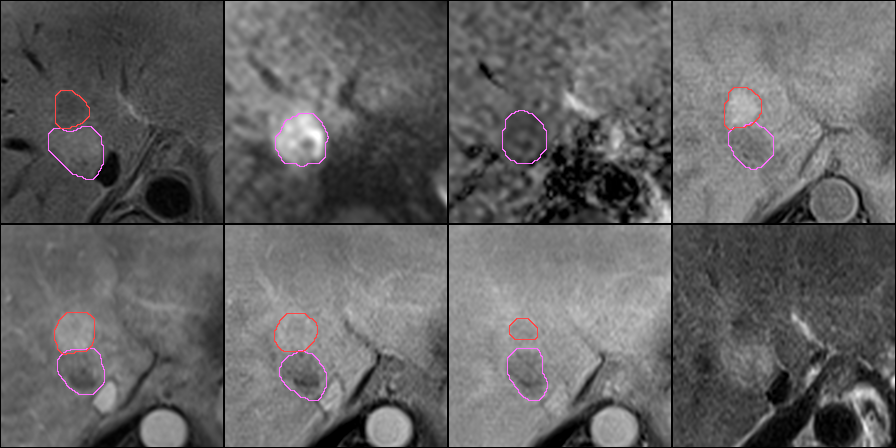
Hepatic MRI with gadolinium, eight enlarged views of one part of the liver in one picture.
Tiles from left to right. Upper row: fat-suppressed T2; high-b DWI; ADC map; pre-contrast T1. Lower row: arterial phase; portal venous phase; delayed phase; T2 HASTE.
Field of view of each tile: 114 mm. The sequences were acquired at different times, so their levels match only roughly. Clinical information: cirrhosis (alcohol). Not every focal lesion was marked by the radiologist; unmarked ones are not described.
FINDINGS: There is a 28 mm segment 8 nodule. It is mildly hyperintense on T2. It is markedly hyperintense on high b-value diffusion. It is visible on the ADC map. It is darker than the liver on pre-contrast T1. It has nearly the same signal as the liver in the arterial phase. It is darker than the liver in the portal venous phase. It is darker than the liver in the delayed phase. An enhancing capsule was recorded for this lesion. Arterial phase hyperenhancement was recorded for this lesion but is not obvious on these views.
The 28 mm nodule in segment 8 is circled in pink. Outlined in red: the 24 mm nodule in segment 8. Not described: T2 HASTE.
Conclusion: 28 mm segment 8 nodule. Major features: arterial phase hyperenhancement and an enhancing capsule. Also recorded: necrosis. LR-5 (definitely HCC). Tissue diagnosis: HCC. Also in view: a 24 mm segment 8 nodule (LR-5, biopsy-proven HCC).